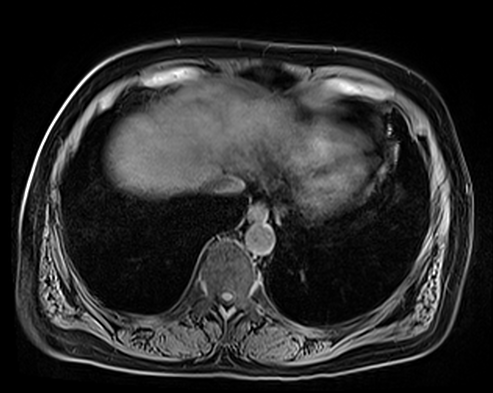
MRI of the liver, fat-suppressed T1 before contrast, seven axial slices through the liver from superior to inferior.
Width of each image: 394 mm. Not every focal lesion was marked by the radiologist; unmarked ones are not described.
Image 1 of 7
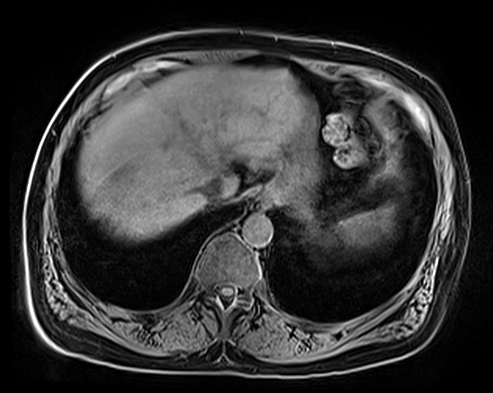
Image 2 of 7
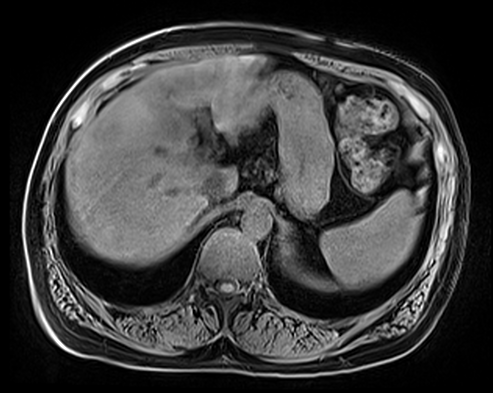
Image 3 of 7: A 35 mm segment VIII observation is about isointense to the liver on pre-contrast T1.
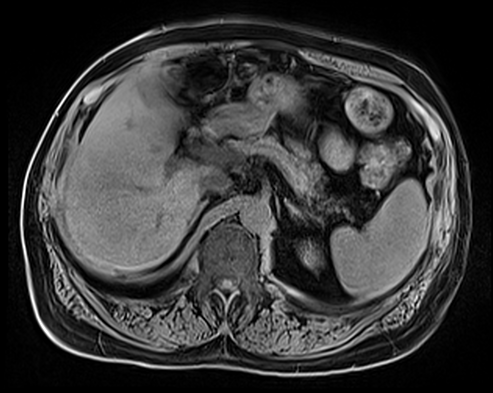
Image 4 of 7
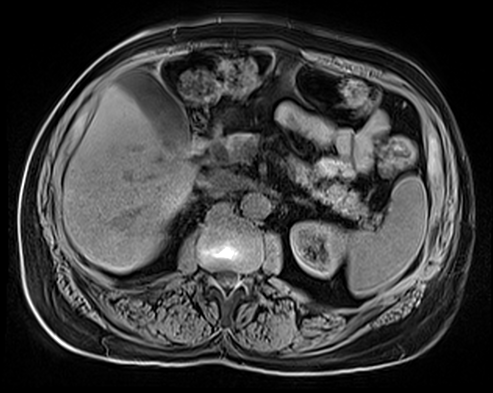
Image 5 of 7
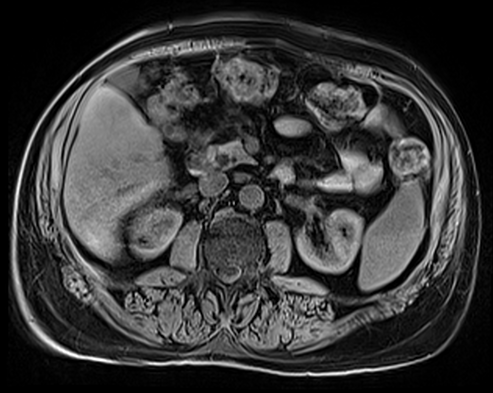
Image 6 of 7
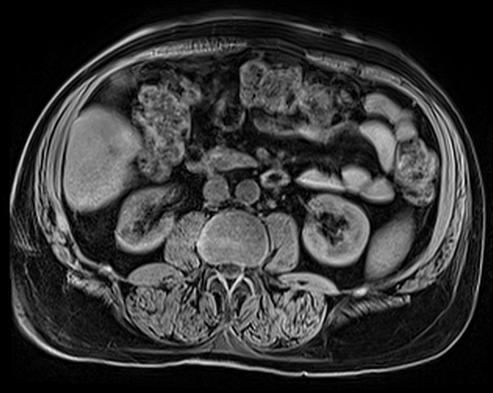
Image 7 of 7
FINDINGS: The 9 mm observation in segment VIII cannot be told from the liver on pre-contrast T1. The observation of 9 mm in segment IV cannot be told from the liver on pre-contrast T1.
Summary: Three lesions marked on this exam: 9 mm observation in segment VIII, LR-4, presumed dysplastic nodule; 35 mm observation in segment VIII, LR-5, biopsy-proven HCC; 9 mm segment IV observation, LR-4, presumed dysplastic nodule. Single tumor, early stage by the Barcelona criteria. Background: cirrhosis. The radiologist recorded moderate cirrhotic distortion.